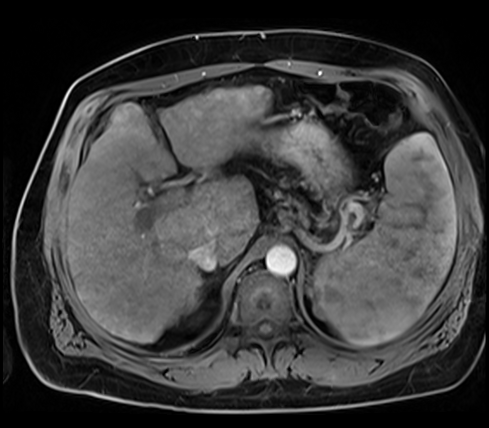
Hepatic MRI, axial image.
T1 fat-sat after contrast, arterial phase.
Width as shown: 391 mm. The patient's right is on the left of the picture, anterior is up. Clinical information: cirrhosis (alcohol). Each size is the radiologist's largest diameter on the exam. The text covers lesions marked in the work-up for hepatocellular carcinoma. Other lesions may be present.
Summary: No HCC was found on this exam.